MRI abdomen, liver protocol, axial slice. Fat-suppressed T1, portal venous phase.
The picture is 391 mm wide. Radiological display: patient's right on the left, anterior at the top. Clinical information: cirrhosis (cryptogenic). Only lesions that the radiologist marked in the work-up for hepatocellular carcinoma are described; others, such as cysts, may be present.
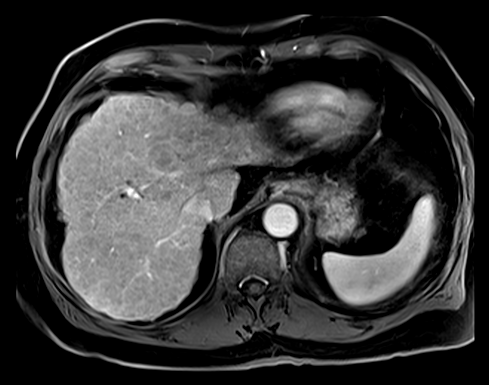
{"findings": "This image shows a 3.1 cm observation in segment 4. It shows washout in the portal venous phase and is bordered by an enhancing capsule."}